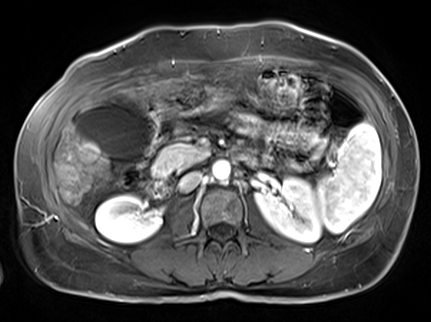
Liver MRI, transverse image.
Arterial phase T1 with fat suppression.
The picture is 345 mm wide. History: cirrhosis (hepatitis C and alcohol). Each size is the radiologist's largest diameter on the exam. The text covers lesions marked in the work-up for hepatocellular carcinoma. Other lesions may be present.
Reading: A 21 mm lesion in segment 6 is seen. It is visible in the arterial phase. An 18 mm lesion in segment 6 is seen. It is brighter than the liver in the arterial phase.
Impression: Whole exam. The 21 mm lesion in segment 6: LR-5, HCC by imaging. The 18 mm lesion in segment 6: LR-5, HCC by imaging.